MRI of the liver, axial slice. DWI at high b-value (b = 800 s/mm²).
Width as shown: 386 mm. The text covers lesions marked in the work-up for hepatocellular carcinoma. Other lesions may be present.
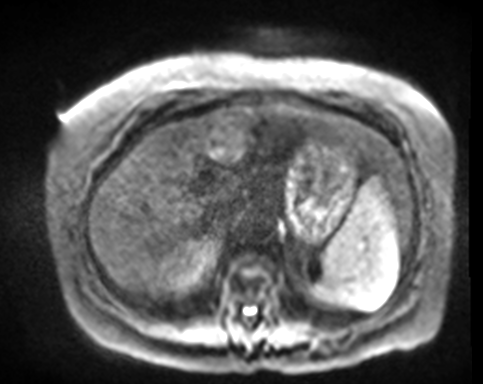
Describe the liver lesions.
There is a 44 mm observation in segment IV. It is hyperintense on high b-value diffusion.
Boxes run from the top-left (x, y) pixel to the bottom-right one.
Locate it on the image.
Bounding box of the observation: (206, 126) to (253, 164).
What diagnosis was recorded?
Reading of the full exam: LR-5 (definitely HCC). HCC by imaging criteria.